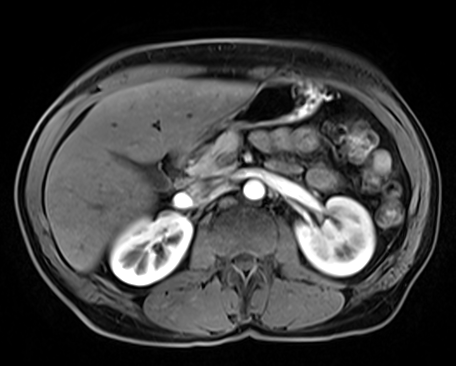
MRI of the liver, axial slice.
Arterial phase T1 with fat suppression.
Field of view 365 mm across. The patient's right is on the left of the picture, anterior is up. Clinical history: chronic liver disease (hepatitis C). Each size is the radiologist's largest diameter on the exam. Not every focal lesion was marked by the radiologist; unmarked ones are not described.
- Impression: No hepatocellular carcinoma was diagnosed in this patient.
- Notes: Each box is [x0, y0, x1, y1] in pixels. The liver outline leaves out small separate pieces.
The liver lies within [46, 80, 254, 269].